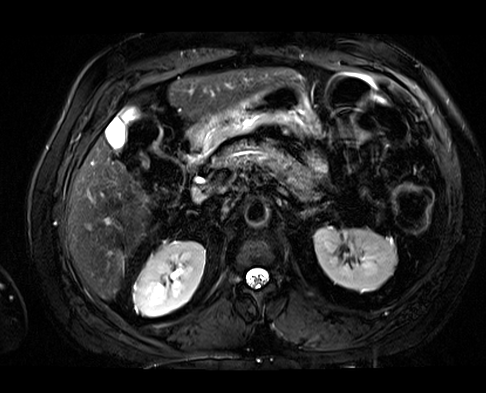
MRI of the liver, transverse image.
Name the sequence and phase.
T2 fat-sat.
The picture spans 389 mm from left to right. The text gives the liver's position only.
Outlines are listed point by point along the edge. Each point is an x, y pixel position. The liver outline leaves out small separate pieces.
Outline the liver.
Liver outline: 104,142 109,145 111,150 111,159 127,171 128,175 144,194 140,225 135,236 122,252 118,275 116,277 113,293 111,294 104,294 89,278 81,263 72,235 72,213 76,183 83,168 94,154 96,148 100,143. A separate part of the liver in this plane: 279,69 285,69 286,72 261,85 249,89 236,98 202,114 197,119 193,119 188,116 181,116 172,99 172,90 179,83 184,81 197,81 239,73 268,72 270,70.